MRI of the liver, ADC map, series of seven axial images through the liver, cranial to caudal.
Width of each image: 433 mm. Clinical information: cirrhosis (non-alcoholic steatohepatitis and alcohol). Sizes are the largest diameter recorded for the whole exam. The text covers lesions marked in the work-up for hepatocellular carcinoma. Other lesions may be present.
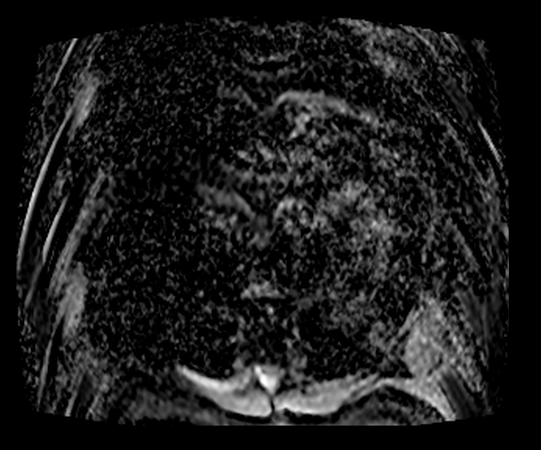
Image 1 of 7
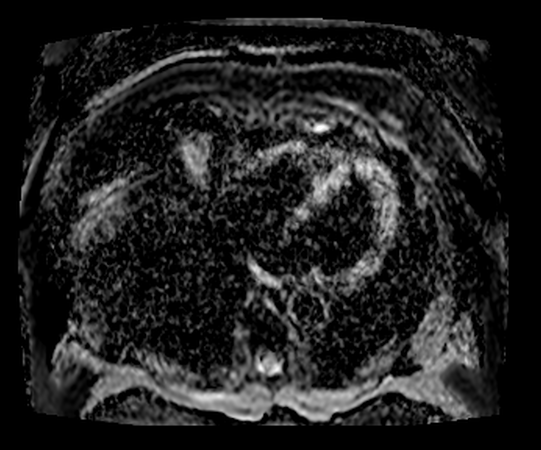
Image 2 of 7
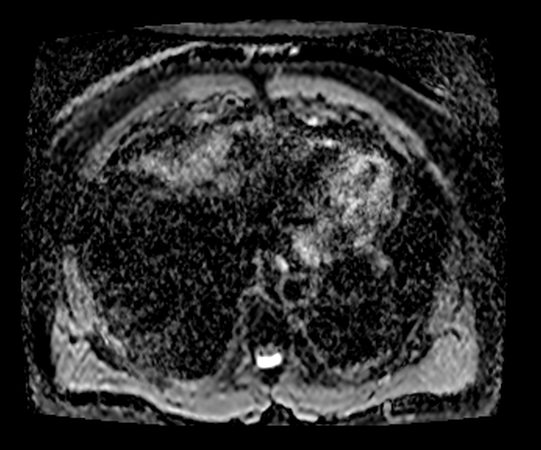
Image 3 of 7
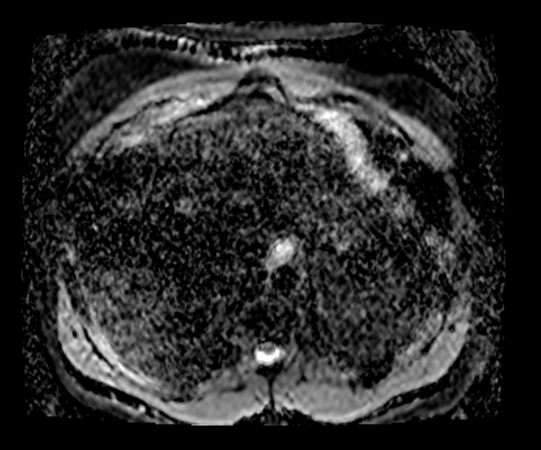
Image 4 of 7
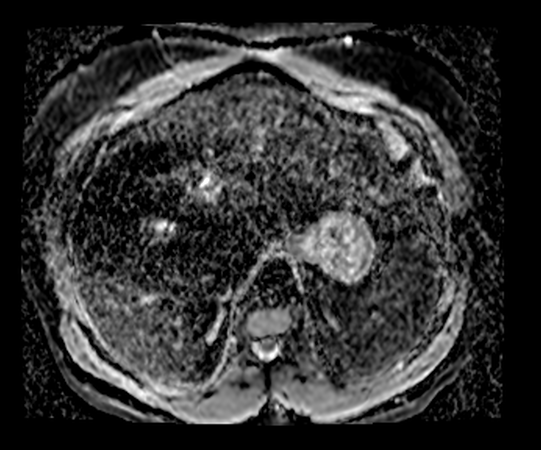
Image 5 of 7
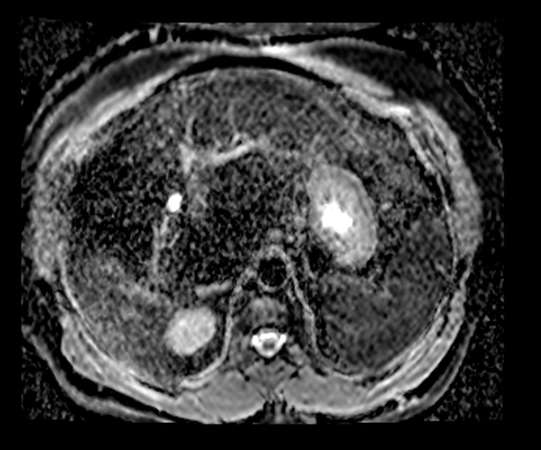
Image 6 of 7
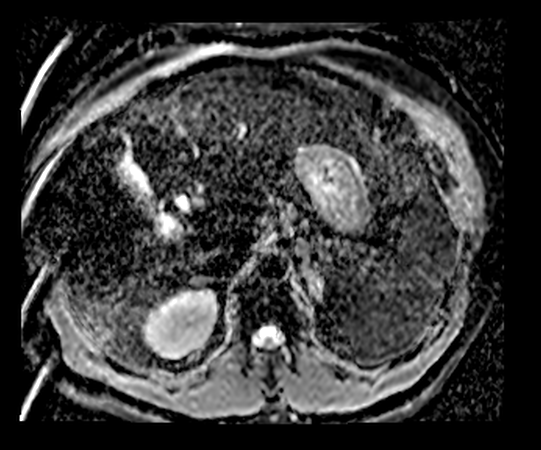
Image 7 of 7
- Impression: No HCC was found on this exam.